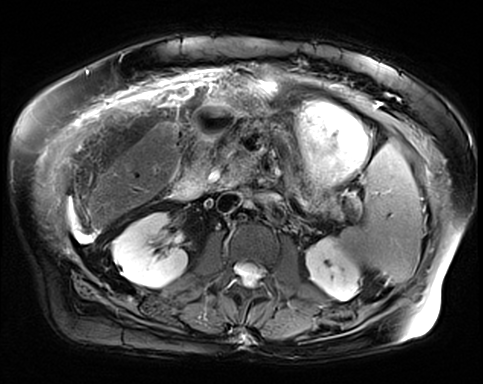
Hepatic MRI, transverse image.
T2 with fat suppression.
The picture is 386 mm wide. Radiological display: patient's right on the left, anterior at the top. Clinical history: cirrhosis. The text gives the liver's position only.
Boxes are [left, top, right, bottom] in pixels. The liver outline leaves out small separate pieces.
The liver lies within [92, 123, 175, 222].